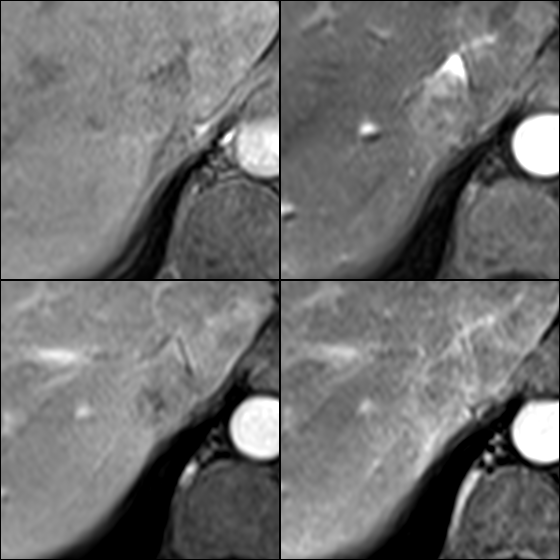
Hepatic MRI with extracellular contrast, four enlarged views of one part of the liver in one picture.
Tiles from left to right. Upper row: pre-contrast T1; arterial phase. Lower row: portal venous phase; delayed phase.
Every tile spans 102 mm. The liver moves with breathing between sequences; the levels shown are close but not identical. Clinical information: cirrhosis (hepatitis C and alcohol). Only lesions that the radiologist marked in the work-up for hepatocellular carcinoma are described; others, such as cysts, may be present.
Description: This image shows a lesion of 32 mm in segment 7. It has nearly the same signal as the liver on pre-contrast T1. It shows arterial phase hyperenhancement. It is darker than the liver in the portal venous phase (washout). It is about isointense to the liver in the delayed phase and has an enhancing capsule.
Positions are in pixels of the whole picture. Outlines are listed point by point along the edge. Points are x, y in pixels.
On the arterial phase tile, the outline of the lesion runs through 444,72 455,76 463,84 474,114 471,132 462,141 444,152 433,152 417,140 409,125 409,110 420,99 424,88.
Summary: 32 mm lesion in segment 7. Major features: arterial phase hyperenhancement, washout and an enhancing capsule. LR-5 (definitely HCC). Biopsy showed moderately differentiated hepatocellular carcinoma.